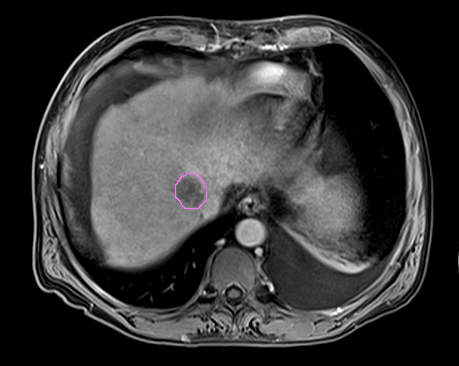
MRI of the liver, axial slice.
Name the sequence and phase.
Fat-suppressed T1, portal venous phase.
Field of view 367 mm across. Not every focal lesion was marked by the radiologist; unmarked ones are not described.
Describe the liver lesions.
Lesion of 28 mm in segment VIII. It is darker than the liver in the portal venous phase. An enhancing capsule in the portal venous phase was recorded for this lesion.
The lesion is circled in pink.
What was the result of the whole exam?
On the whole exam it was read as LI-RADS LR-5. Tissue diagnosis: HCC.